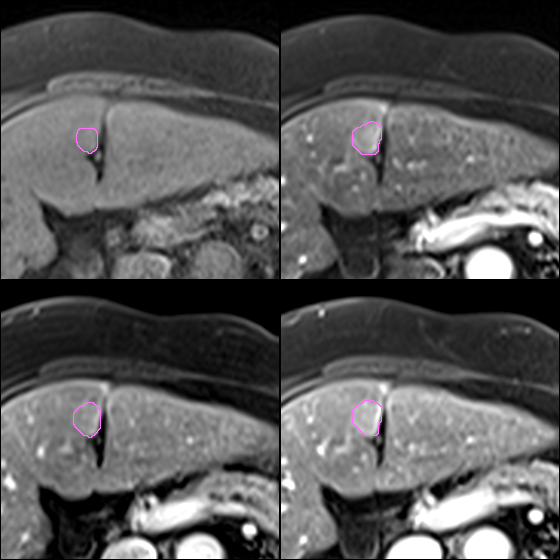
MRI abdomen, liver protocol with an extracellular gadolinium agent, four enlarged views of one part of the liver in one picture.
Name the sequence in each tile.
Top row, left to right: pre-contrast T1; arterial phase. Bottom row: portal venous phase; delayed phase.
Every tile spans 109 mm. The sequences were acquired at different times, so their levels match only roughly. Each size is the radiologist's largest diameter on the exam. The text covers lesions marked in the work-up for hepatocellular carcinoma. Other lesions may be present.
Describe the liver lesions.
There is a lesion of 14 mm in segment 4. It is about isointense to the liver on pre-contrast T1. It shows arterial phase hyperenhancement. It is brighter than the liver in the portal venous phase. It is brighter than the liver in the delayed phase. The radiologist also recorded an enhancing capsule. Washout was recorded for this lesion but is not obvious on these views.
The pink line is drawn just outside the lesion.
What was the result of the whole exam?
14 mm segment 4 lesion. Major features: arterial phase hyperenhancement, washout and an enhancing capsule. LI-RADS LR-5. Biopsy: well differentiated hepatocellular carcinoma.